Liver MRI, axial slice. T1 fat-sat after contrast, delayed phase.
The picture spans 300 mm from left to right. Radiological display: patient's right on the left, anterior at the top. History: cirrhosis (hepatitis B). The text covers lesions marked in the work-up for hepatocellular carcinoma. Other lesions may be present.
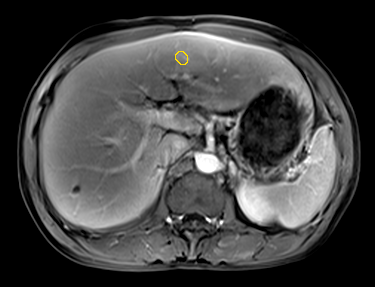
A 12 mm segment 2 lesion is seen. It has nearly the same signal as the liver in the delayed phase and has no enhancing capsule. It is cut away from its widest part here. The radiologist also recorded washout in the delayed phase, which is at most subtle on this image.
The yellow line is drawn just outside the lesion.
Reading of the full exam: LI-RADS category LR-5 (definitely HCC). HCC by imaging criteria.